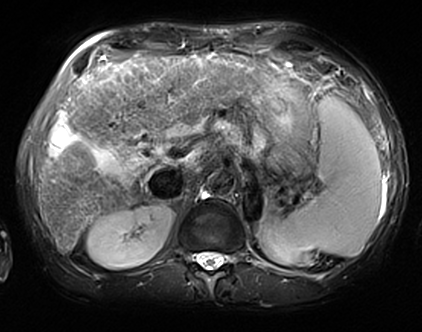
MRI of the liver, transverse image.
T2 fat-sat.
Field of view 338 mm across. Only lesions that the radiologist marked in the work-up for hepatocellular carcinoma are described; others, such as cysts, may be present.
{"findings": "There is a 2.9 cm segment V nodule. It is mildly hyperintense on T2."}